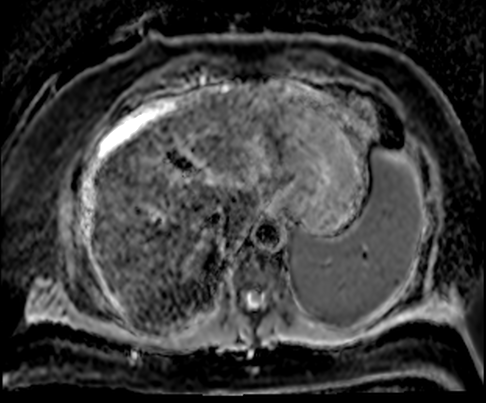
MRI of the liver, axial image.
ADC map.
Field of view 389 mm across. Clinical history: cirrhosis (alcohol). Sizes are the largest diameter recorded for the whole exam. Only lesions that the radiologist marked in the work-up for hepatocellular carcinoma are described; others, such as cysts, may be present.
- Impression: This patient had no HCC.